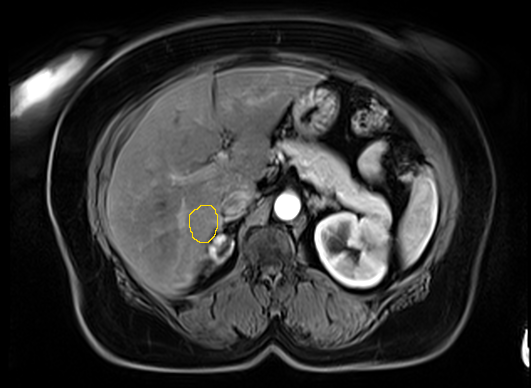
MRI abdomen, liver protocol, axial slice.
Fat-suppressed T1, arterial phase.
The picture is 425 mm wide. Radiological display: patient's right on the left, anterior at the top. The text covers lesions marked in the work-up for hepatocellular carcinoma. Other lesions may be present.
Reading: There is a 30 mm lesion in segment VII. It shows faint arterial phase hyperenhancement.
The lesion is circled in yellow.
Impression: With all sequences, the radiologist's category is LR-5 (definitely HCC). Tissue diagnosis: well differentiated HCC.